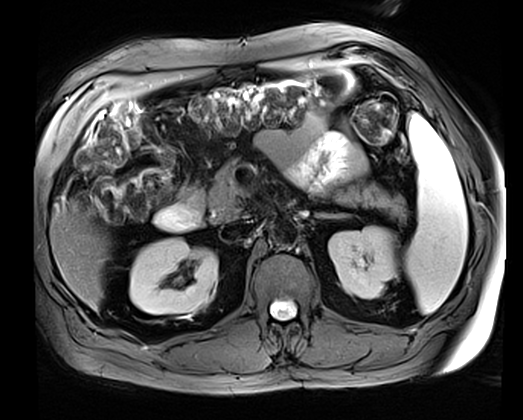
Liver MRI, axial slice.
T2 fat-sat.
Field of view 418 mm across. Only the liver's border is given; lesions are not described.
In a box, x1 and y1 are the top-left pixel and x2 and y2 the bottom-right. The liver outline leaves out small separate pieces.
Bounding box of the liver: x1=50 y1=210 x2=110 y2=304.